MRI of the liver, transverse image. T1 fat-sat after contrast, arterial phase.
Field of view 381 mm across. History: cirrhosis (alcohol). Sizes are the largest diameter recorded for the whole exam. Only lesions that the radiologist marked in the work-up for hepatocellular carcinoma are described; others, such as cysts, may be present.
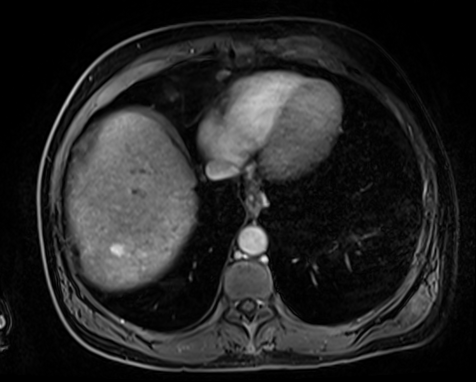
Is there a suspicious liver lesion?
A 13 mm segment 7 nodule is seen. It enhances more than the liver in the arterial phase.
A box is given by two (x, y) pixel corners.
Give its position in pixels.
Bounding box of the nodule: (110, 244)-(123, 257). Box from a second reader's outline: (111, 245)-(125, 257).
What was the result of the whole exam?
Reading of the full exam: LI-RADS LR-2. Final label: hemangioma.